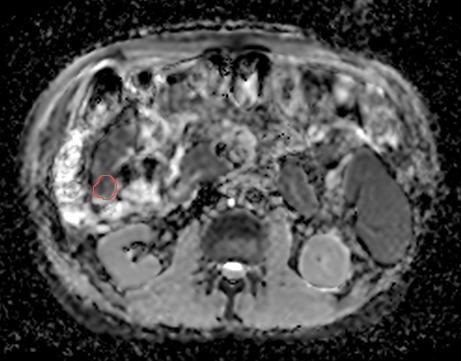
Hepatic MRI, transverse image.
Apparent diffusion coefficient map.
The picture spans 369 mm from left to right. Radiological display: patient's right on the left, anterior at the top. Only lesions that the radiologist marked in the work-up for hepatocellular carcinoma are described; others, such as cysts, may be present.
Description: There is a 2.3 cm nodule in segment VI. It can be seen on the ADC map. This slice passes off its center.
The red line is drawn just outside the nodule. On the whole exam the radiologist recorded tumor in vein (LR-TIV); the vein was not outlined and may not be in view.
Conclusion: Recorded diagnosis: HCC.